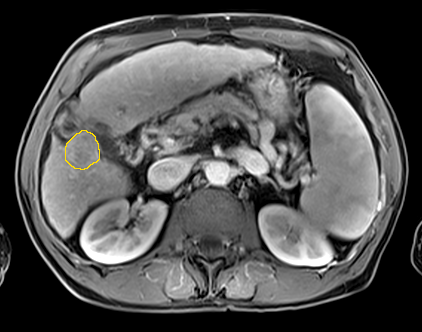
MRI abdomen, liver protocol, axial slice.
Fat-suppressed T1, portal venous phase.
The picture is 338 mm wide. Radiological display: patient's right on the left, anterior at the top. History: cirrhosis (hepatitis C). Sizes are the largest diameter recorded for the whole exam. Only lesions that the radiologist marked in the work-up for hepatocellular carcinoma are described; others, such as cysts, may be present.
{"findings": "29 mm segment V lesion. It shows subtle washout in the portal venous phase and is bordered by an enhancing capsule.",
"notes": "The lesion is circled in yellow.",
"impression": "Reading of the full exam: LI-RADS LR-5. Tissue diagnosis: well differentiated HCC."}